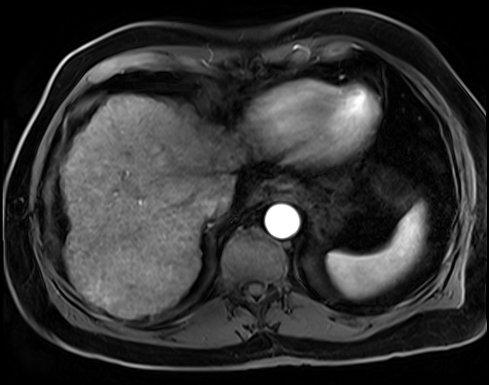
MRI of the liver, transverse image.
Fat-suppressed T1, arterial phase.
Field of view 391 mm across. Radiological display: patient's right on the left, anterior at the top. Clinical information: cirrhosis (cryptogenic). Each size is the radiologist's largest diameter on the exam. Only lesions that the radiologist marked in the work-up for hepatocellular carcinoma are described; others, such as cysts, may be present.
Findings: A lesion of 31 mm in segment IV is seen. It is about isointense to the liver in the arterial phase. The radiologist also recorded arterial phase hyperenhancement, which is hard to see on this image.
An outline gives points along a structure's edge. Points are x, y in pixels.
The outline of the lesion runs through (157, 142) (164, 142) (169, 144) (174, 153) (176, 166) (171, 172) (164, 172) (159, 170) (150, 161) (150, 151) (153, 145).
Conclusion: On the whole exam it was read as LR-5 (definitely HCC). HCC by imaging criteria.